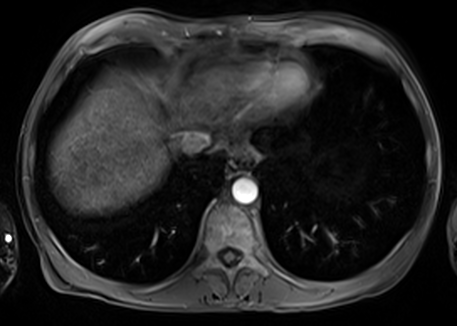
MRI of the liver, T1 fat-sat after contrast, arterial phase, series of seven axial images through the liver, cranial to caudal.
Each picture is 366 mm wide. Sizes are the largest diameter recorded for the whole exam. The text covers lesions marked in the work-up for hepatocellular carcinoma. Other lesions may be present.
Image 1
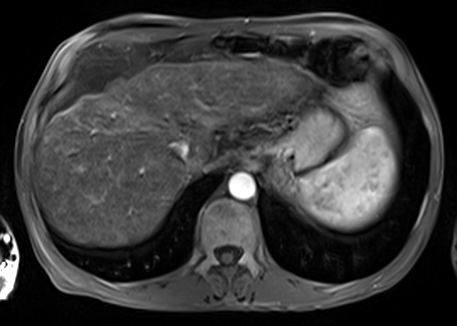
Image 2
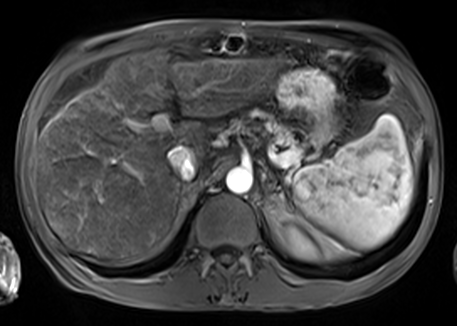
Image 3
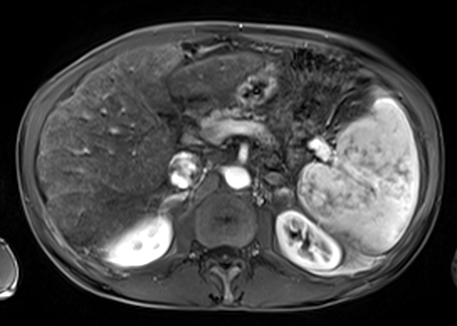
Image 4
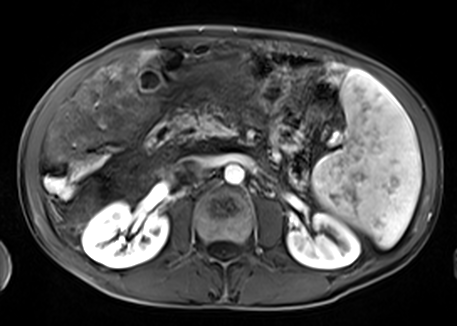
Image 5
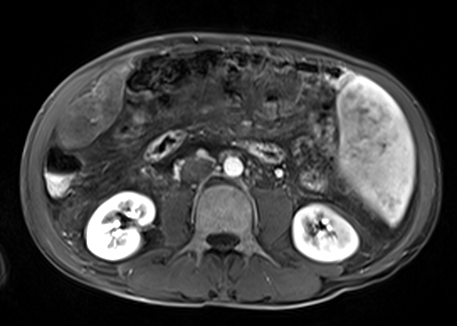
Image 6
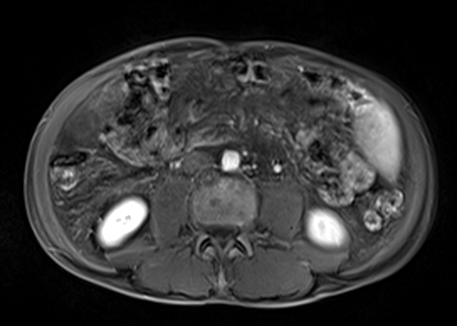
Image 7
Conclusion: No HCC was found on this exam. Background: cirrhosis.